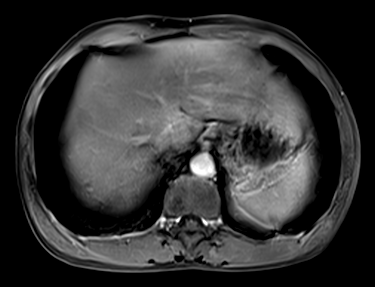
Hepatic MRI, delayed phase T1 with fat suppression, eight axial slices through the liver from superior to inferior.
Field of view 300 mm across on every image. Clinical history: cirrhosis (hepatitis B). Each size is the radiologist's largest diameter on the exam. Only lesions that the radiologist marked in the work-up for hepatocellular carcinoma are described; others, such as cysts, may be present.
1. A 10 mm segment 7 lesion is darker than the liver in the delayed phase (washout).
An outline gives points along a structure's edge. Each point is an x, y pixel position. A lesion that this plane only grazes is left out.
Outline of the lesion in segment 7: (86, 179) (90, 179) (92, 181) (92, 188) (89, 189) (86, 187) (84, 183).
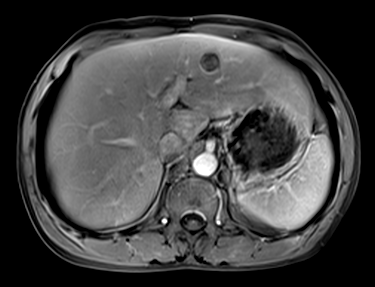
2. A lesion of 18 mm in segment 2 is darker than the liver in the delayed phase (washout). The outline of the 18 mm lesion in segment 2 runs through (209, 51) (215, 53) (220, 61) (220, 65) (212, 73) (203, 71) (200, 68) (199, 62) (200, 56) (203, 53).
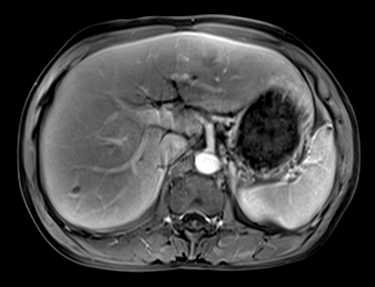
3. A 12 mm segment 2 lesion is about isointense to the liver in the delayed phase and has no enhancing capsule. Outline of the 12 mm lesion in segment 2: (179, 54) (186, 58) (186, 62) (181, 62) (176, 59).
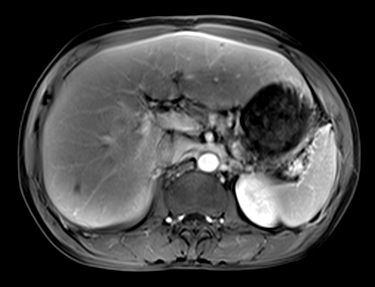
4. A 14 mm lesion in segment 5 is darker than the liver in the delayed phase (washout). Outline of the lesion in segment 5: (117, 117) (123, 117) (126, 120) (126, 126) (124, 128) (119, 128) (114, 124) (114, 120).
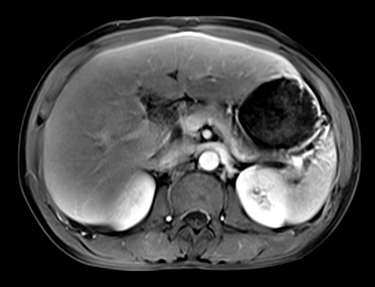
5.
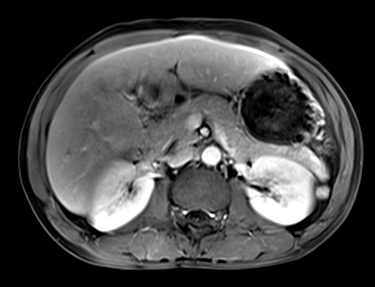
6.
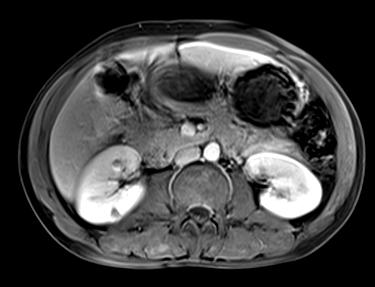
7.
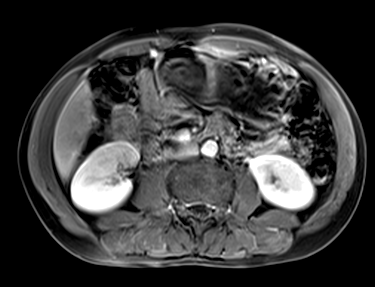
8.
Impression: Four lesions marked on this exam: 10 mm segment 7 lesion, LR-5, HCC by imaging; lesion of 14 mm in segment 5, LR-5, HCC by imaging; lesion of 12 mm in segment 2, LR-5, HCC by imaging; lesion of 18 mm in segment 2, LR-5, HCC by imaging. Multiple tumors, beyond early stage by the Barcelona criteria. The radiologist recorded mild cirrhotic distortion.